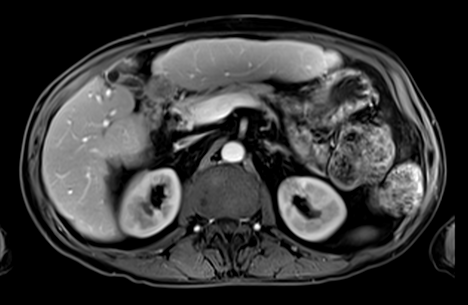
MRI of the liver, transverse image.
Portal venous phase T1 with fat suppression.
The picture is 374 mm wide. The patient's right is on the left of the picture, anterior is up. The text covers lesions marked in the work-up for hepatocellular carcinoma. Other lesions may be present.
- Findings: Observation of 26 mm in segment 3. It is darker than the liver in the portal venous phase (washout). The radiologist also recorded an enhancing capsule in the portal venous phase.
- Impression: With all sequences, the radiologist's category is LR-5 (definitely HCC). Biopsy showed poorly differentiated hepatocellular carcinoma.